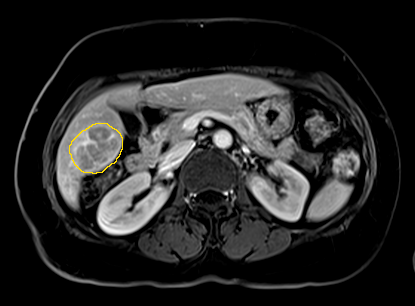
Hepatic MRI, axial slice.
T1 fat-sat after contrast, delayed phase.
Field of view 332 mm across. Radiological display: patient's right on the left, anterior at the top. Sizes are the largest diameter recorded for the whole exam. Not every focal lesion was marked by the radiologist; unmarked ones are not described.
Mass of 4.7 cm in segment 5. It washes out in the delayed phase and is bordered by an enhancing capsule.
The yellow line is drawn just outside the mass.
With all sequences, the radiologist's category is LI-RADS LR-5. Tissue diagnosis: well differentiated HCC.